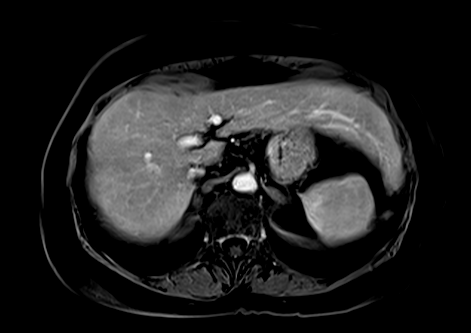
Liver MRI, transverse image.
Fat-suppressed T1, portal venous phase.
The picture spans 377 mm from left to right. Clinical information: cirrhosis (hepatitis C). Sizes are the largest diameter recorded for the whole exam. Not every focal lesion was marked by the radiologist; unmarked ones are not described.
Description: There is a nodule of 1.6 cm in segment VIII. It stays brighter than the liver in the portal venous phase (no washout). It is cut away from its widest part here. The radiologist also recorded an enhancing capsule in the portal venous phase.
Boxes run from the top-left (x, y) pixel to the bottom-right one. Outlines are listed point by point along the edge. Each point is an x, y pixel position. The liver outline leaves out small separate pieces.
Bounding box of the nodule: (148, 164) to (159, 174).
Impression: Recorded diagnosis: HCC.
The outline of the liver runs through 307,86 329,87 353,93 381,112 399,154 398,163 401,178 394,188 387,190 378,164 363,148 334,132 316,126 273,128 266,125 218,132 218,130 228,126 235,115 226,116 220,113 210,113 202,129 179,132 175,136 177,146 186,152 205,148 212,142 221,143 223,146 212,162 191,162 189,164 186,177 191,179 193,187 181,214 167,232 156,239 147,239 124,233 109,222 93,199 92,180 96,172 96,162 92,150 93,136 106,113 128,95 148,93 174,97 204,97 225,95 237,90.